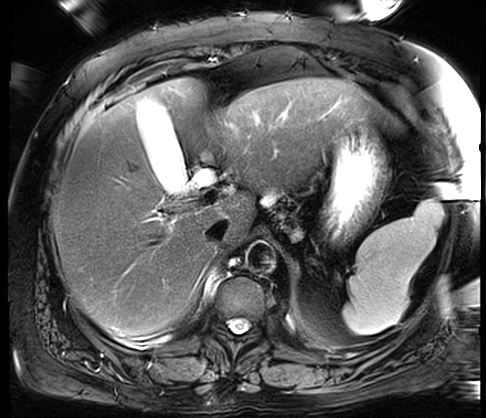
Liver MRI, axial image.
T2 fat-sat.
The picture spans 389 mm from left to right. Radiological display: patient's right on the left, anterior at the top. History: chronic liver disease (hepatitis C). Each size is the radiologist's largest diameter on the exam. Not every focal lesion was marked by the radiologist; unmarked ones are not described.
This patient had no HCC.
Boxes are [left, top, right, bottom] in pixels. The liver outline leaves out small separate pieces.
Bounding box of the liver: [60, 80, 407, 330].